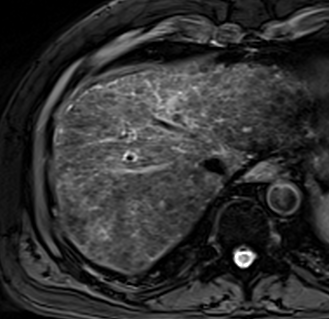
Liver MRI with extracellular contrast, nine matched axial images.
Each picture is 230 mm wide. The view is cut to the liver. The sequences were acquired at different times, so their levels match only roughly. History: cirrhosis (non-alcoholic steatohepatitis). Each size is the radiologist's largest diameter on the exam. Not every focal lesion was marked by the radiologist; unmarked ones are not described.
(1/9) T2 with fat suppression. A 12 mm segment IV lesion is brighter than the liver on T2.
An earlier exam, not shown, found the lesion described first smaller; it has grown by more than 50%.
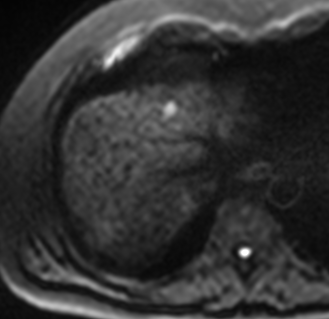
(2/9) DWI at high b-value (b = 800 s/mm²). The lesion has high signal on high b-value diffusion.
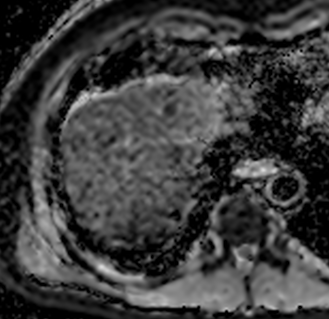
(3/9) Apparent diffusion coefficient map. The lesion has a lower ADC than the liver.
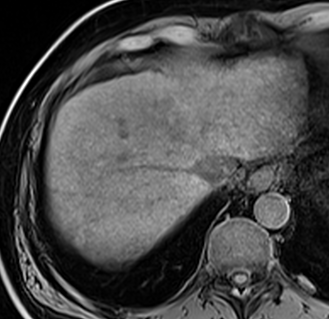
(4/9) Pre-contrast T1 with fat suppression. The lesion has low signal on pre-contrast T1.
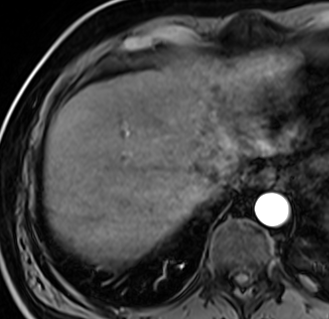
(5/9) Arterial phase, first of three in one breath-hold.
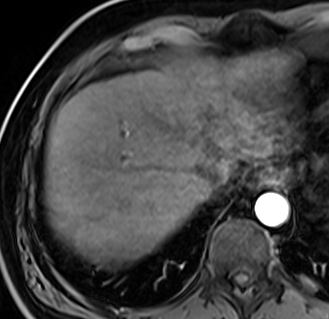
(6/9) Arterial phase, second of three in one breath-hold.
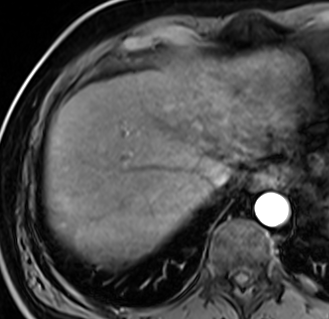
(7/9) Third of three arterial acquisitions. The lesion enhances more than the liver in the arterial phase.
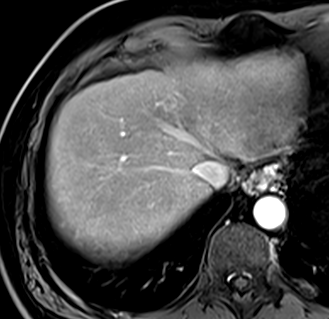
(8/9) Portal venous phase T1 with fat suppression. The lesion has nearly the same signal as the liver in the portal venous phase and has an enhancing capsule.
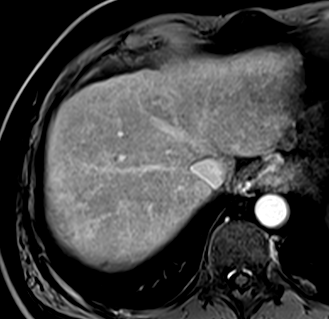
(9/9) Fat-suppressed T1, delayed phase. The lesion is partly darker than the liver in the delayed phase (subtle washout) and is bordered by an enhancing capsule.
Findings: It restricts diffusion: bright at high b-value and dark on the ADC map.
Impression: Lesion of 12 mm in segment IV. Major LI-RADS features recorded: arterial phase hyperenhancement, washout, an enhancing capsule and threshold growth. LI-RADS category LR-5 (definitely HCC). Diagnosed as hepatocellular carcinoma on imaging.